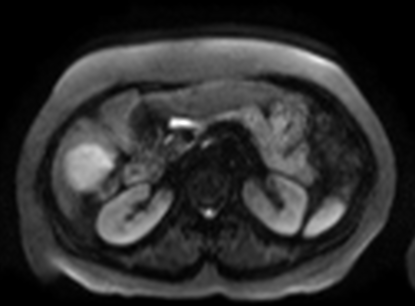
MRI of the liver, axial image.
Diffusion-weighted, high b-value (b = 800).
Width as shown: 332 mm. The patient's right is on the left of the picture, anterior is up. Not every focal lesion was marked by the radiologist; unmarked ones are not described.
Findings: There is a 4.7 cm mass in segment 5. It is brighter than the liver on high b-value diffusion.
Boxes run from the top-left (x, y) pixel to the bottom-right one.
The mass lies within (62, 148) to (114, 193).
Conclusion: With all sequences, the radiologist's category is LI-RADS LR-5. Biopsy showed well differentiated hepatocellular carcinoma.